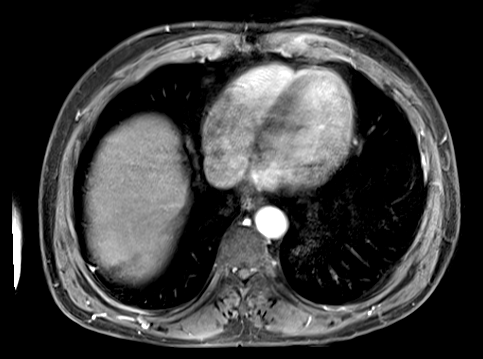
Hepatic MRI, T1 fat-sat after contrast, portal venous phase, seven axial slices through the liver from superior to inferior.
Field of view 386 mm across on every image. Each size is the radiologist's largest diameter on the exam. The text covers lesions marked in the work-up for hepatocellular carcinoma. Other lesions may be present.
Image 1
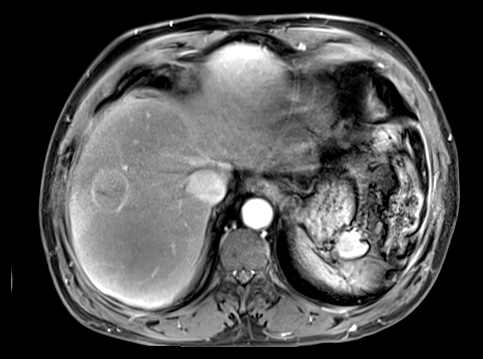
Image 2: A 21 mm segment 8 lesion is about isointense to the liver in the portal venous phase. A 37 mm segment 8 lesion is about isointense to the liver in the portal venous phase and is bordered by an enhancing capsule.
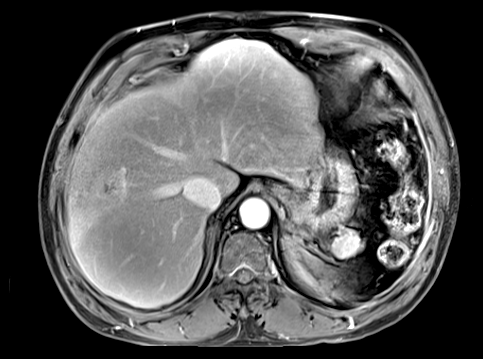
Image 3: The 21 mm lesion in segment 8 is seen again. The 37 mm lesion in segment 8 is seen again.
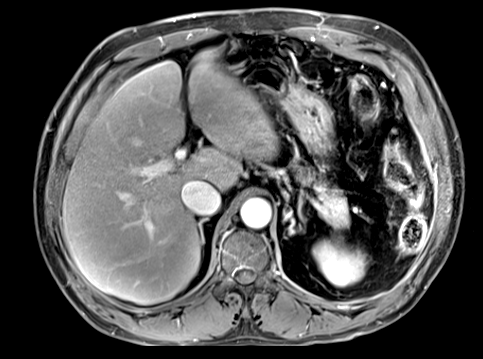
Image 4
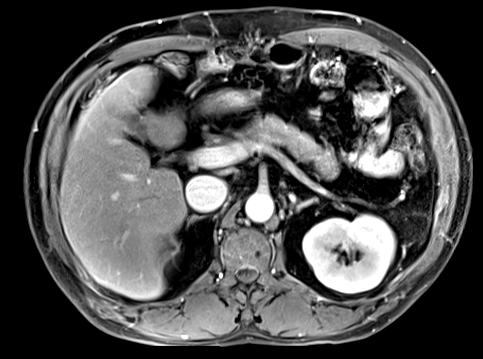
Image 5
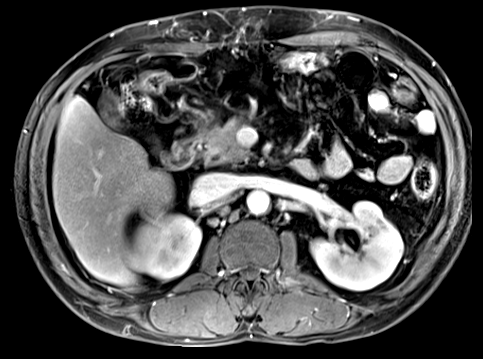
Image 6
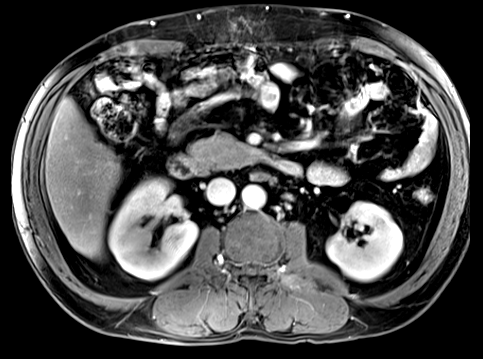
Image 7
Summary: Marked on the whole exam (two): lesion of 37 mm in segment 8, LR-5, biopsy-proven HCC; 21 mm segment 8 lesion, LR-5, HCC by imaging. Recorded pattern: multiple tumors; Barcelona criteria: beyond early stage. Known cirrhosis. The radiologist recorded moderate cirrhotic distortion.